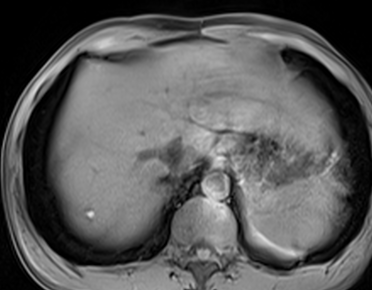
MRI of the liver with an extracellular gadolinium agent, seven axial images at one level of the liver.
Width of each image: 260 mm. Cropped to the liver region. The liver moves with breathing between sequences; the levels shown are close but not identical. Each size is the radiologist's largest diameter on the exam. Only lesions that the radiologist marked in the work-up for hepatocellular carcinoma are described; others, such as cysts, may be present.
1. Pre-contrast T1 with fat suppression. A nodule of 10 mm in segment 7 has high signal on pre-contrast T1.
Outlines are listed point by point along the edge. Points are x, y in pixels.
The outline of the nodule runs through (86, 208) (93, 209) (93, 217) (91, 219) (88, 219) (84, 213).
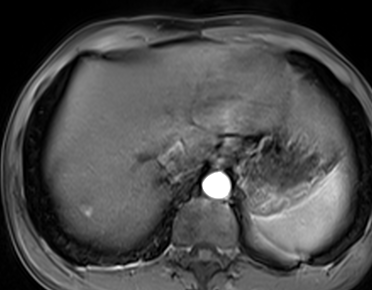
2. Fat-suppressed T1, arterial phase. The nodule is brighter than the liver in the arterial phase. The outline of the nodule runs through (83, 204) (92, 208) (90, 215) (86, 215) (81, 211) (81, 206).
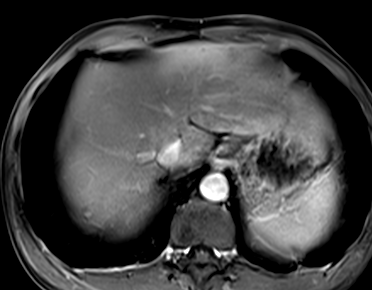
3. Portal venous phase T1 with fat suppression. The nodule shows washout in the portal venous phase and shows no capsule. The outline of the nodule runs through (83, 209) (87, 209) (92, 216) (87, 218) (83, 214).
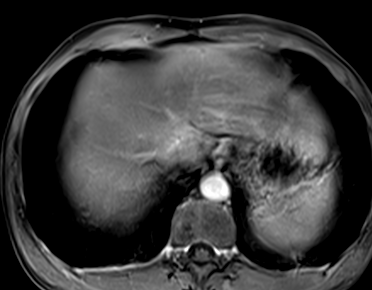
4. Delayed phase T1 with fat suppression. The nodule washes out in the delayed phase. The outline of the nodule runs through (85, 203) (90, 207) (90, 210) (87, 213) (81, 211) (81, 205).
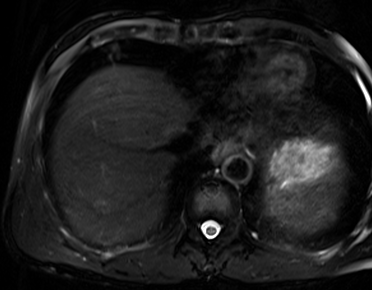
5. T2 fat-sat. The nodule is visible on T2. Outline of the nodule: (97, 201) (104, 201) (108, 206) (108, 210) (97, 210) (95, 208).
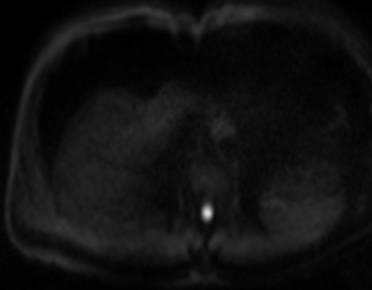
6. Diffusion-weighted, high b-value (b = 600 s/mm²). The nodule has no correlate on high b-value diffusion.
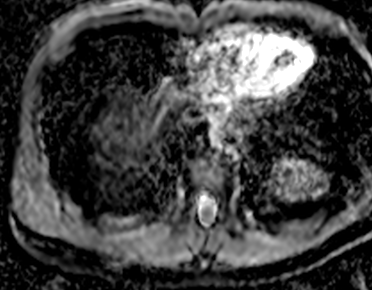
7. Apparent diffusion coefficient map. The nodule is not visible on the ADC map.
- Findings: There is no restricted diffusion.
- Impression: 10 mm segment 7 nodule. Further features on the exam: blood products in the lesion. LR-5, definitely HCC. Diagnosed as hepatocellular carcinoma on imaging.